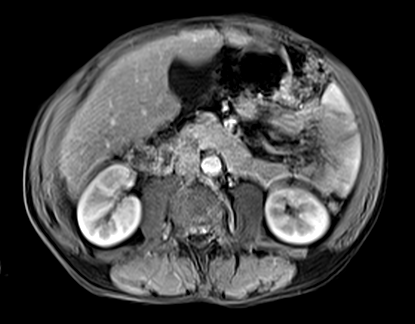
Liver MRI, transverse image.
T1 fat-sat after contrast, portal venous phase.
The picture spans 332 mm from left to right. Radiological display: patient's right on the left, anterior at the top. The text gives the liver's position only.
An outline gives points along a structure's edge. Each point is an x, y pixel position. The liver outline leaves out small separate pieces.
Liver outline: (197, 34) (217, 34) (220, 35) (223, 41) (219, 42) (209, 55) (203, 58) (190, 58) (184, 53) (179, 52) (172, 55) (168, 60) (163, 75) (163, 83) (174, 102) (174, 111) (143, 134) (116, 145) (83, 177) (77, 189) (74, 191) (64, 165) (65, 145) (71, 133) (92, 105) (105, 81) (117, 66) (126, 62) (133, 56) (159, 47) (169, 41). Another part of it: (230, 34) (244, 37) (249, 43) (237, 43) (233, 40) (227, 40) (225, 38).